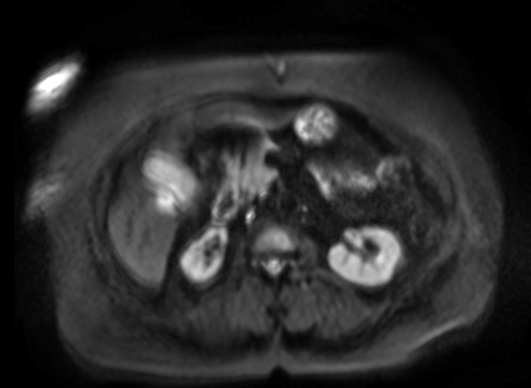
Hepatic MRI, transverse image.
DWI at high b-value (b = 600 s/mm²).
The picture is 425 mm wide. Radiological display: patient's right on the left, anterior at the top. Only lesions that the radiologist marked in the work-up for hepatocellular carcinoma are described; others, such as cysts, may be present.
There is a lesion of 18 mm in segment V. It is markedly hyperintense on high b-value diffusion.